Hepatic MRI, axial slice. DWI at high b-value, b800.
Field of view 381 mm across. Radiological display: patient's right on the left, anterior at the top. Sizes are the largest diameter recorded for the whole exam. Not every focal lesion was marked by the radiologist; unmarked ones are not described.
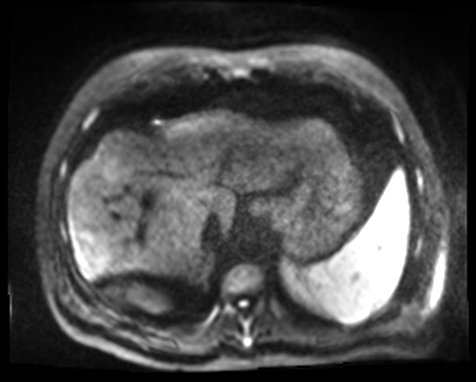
FINDINGS: A 28 mm segment 8 lesion is seen. It is hyperintense on high b-value diffusion.
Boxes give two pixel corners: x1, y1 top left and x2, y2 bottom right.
Bounding box of the lesion: x1=104 y1=158 x2=127 y2=182.